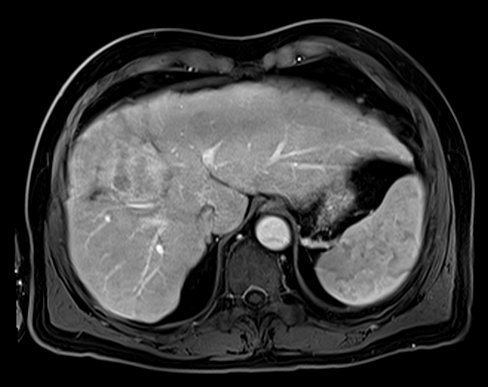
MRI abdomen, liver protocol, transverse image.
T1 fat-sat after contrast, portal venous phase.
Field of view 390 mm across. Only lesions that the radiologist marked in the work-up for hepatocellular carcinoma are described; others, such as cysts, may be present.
Description: 70 mm lesion in segment 8. It has nearly the same signal as the liver in the portal venous phase and is bordered by an enhancing capsule. The radiologist also recorded washout in the portal venous phase, which is at most subtle on this image.
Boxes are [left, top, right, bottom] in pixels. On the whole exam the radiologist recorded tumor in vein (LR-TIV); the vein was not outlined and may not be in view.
Bounding box of the lesion: [113, 141, 164, 198].